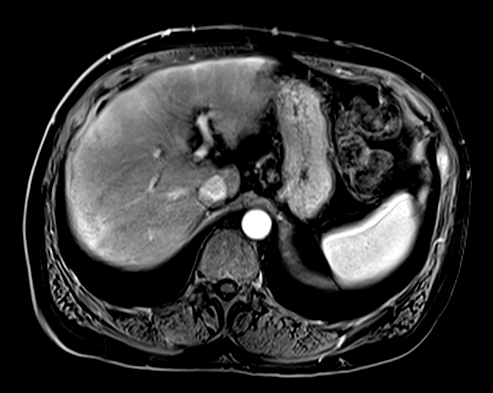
MRI of the liver, transverse image.
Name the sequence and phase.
T1 fat-sat after contrast, portal venous phase.
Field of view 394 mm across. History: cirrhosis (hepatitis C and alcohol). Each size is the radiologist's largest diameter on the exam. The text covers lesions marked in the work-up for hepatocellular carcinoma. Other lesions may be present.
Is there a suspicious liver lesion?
A 35 mm segment VIII lesion is seen. It is brighter than the liver in the portal venous phase and has no enhancing capsule. The radiologist also recorded washout in the portal venous phase, which is hard to see on this image.
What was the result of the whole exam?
With all sequences, the radiologist's category is LI-RADS LR-5. Tissue diagnosis: well differentiated HCC.